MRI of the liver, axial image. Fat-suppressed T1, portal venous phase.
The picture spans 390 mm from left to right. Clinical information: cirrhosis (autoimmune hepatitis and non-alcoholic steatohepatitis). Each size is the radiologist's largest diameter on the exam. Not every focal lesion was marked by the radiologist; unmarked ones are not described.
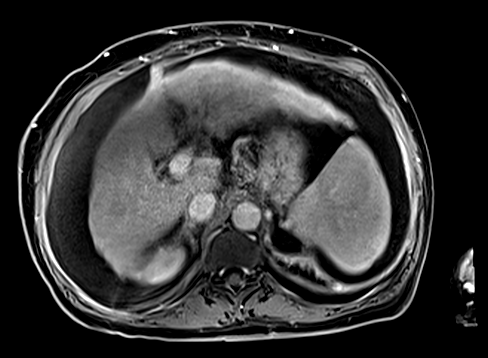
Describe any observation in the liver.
There is a 15 mm segment 6 observation. It is darker than the liver in the portal venous phase (washout) and shows no capsule. There is an 18 mm observation in segment 3. It is about isointense to the liver in the portal venous phase. This slice passes off its center. Washout in the portal venous phase was recorded for this lesion and is subtle at most on this image.
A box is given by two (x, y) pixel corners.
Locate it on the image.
Bounding box of the observation in segment 6: (111, 203)-(126, 215). Position of the observation in segment 3: (199, 74)-(212, 82).